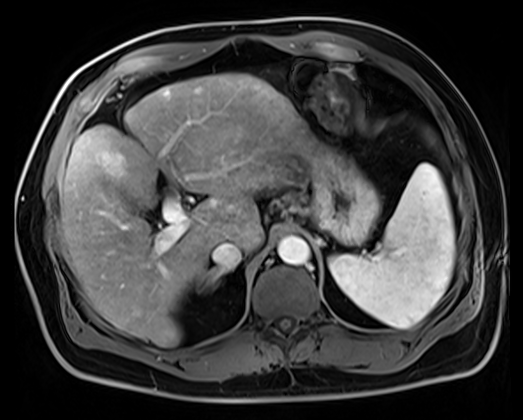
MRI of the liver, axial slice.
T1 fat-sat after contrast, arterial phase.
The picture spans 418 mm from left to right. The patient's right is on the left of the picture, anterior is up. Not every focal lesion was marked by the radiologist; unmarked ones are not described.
FINDINGS: There is a 3.2 cm lesion in segment 4. It enhances more than the liver in the arterial phase.
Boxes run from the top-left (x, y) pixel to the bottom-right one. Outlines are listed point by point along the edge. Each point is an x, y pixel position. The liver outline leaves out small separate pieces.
Bounding box of the lesion: (97, 153) to (126, 181).
The outline of the liver runs through 221,80 252,83 268,92 304,125 312,138 314,149 311,152 291,153 280,163 276,170 276,179 269,186 249,191 248,201 259,234 256,242 247,246 233,237 221,236 208,246 205,264 181,278 173,297 161,309 162,320 171,332 169,339 151,331 133,331 97,303 82,277 67,199 67,171 71,156 79,142 95,130 108,130 127,137 152,159 152,198 150,202 136,206 135,221 148,239 180,227 210,202 217,191 195,191 185,186 162,167 147,142 127,124 127,118 177,87.